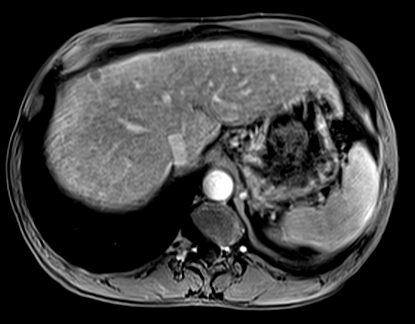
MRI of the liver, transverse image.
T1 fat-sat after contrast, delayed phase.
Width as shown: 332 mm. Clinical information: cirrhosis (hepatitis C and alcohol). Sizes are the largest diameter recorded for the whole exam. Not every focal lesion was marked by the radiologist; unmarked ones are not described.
Description: Nodule of 17 mm in segment 8. It washes out in the delayed phase. The radiologist also recorded an enhancing capsule in the delayed phase.
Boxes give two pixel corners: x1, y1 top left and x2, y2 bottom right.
Bounding box of the nodule: x1=87 y1=68 x2=102 y2=85.
Impression: On the whole exam it was read as LI-RADS category LR-5 (definitely HCC). Diagnosed as hepatocellular carcinoma on imaging.